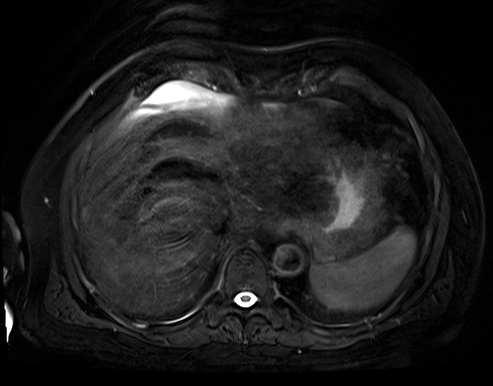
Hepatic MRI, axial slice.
Fat-suppressed T2.
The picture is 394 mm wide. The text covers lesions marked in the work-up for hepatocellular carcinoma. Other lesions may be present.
Conclusion: No HCC was found on this exam. Background: cirrhosis.